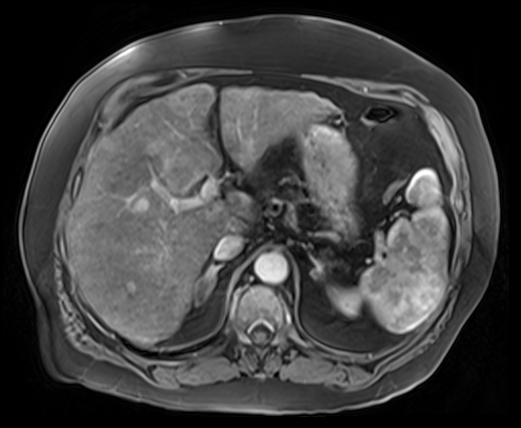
Hepatic MRI, axial slice.
T1 fat-sat after contrast, arterial phase.
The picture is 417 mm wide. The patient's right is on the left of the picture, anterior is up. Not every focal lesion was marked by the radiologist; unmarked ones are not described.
Description: There is an observation of 11 mm in segment VII. It enhances more than the liver in the arterial phase. There is a 14 mm segment V observation. It is hyperenhancing in the arterial phase.
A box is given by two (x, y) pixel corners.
Position of the observation in segment VII: (127, 282)-(135, 292). The observation in segment V lies within (134, 198)-(148, 211).